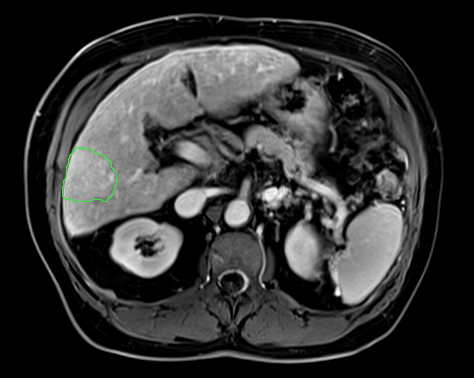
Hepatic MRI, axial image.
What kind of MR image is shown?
Fat-suppressed T1, delayed phase.
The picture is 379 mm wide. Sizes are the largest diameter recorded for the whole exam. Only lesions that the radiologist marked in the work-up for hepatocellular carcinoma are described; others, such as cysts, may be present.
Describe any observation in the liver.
This image shows a 6.3 cm lesion in segments 5, 6, 7 and 8. It stays brighter than the liver in the delayed phase (no washout) and has no enhancing capsule. This slice passes off its center.
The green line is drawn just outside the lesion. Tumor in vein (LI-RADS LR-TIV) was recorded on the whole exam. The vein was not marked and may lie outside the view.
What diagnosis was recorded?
Tissue diagnosis: HCC.